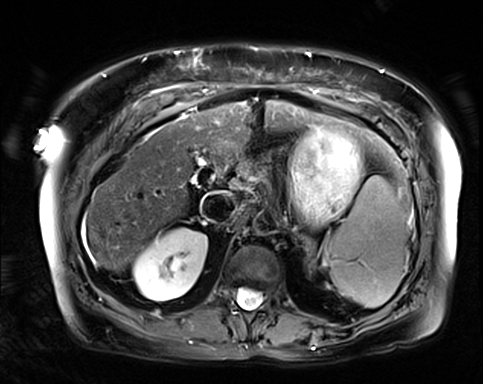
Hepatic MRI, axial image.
T2 with fat suppression.
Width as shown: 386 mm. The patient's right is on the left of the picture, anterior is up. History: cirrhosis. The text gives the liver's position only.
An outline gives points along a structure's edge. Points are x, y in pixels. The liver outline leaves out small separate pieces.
The outline of the liver runs through 244,102 248,105 249,110 247,118 248,140 245,145 230,157 223,160 217,160 203,142 193,143 190,145 187,148 187,153 190,159 189,179 184,184 184,188 189,193 189,205 187,210 156,230 149,241 146,242 122,268 115,271 107,267 94,254 89,242 89,236 91,234 89,231 89,215 91,213 92,198 103,182 110,178 121,167 128,164 144,146 150,143 153,138 166,127 184,118 189,118 202,112. A separate part of the liver in this plane: 269,101 274,103 288,103 306,114 321,115 338,123 347,124 358,129 369,131 385,143 405,173 383,160 361,137 348,131 346,128 342,128 333,123 303,122 289,128 269,129 267,122 267,103.